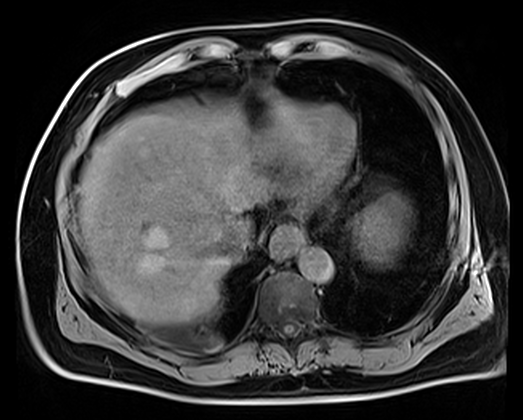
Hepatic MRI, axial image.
Fat-suppressed T1 before contrast.
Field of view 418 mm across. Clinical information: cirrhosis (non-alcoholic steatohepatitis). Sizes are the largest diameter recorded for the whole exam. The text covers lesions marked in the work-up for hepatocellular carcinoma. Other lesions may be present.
This image shows an observation of 26 mm in segment VIII. It is brighter than the liver on pre-contrast T1. On the whole exam it was read as LI-RADS LR-3. Recorded as a presumed dysplastic nodule; not diagnosed as HCC.